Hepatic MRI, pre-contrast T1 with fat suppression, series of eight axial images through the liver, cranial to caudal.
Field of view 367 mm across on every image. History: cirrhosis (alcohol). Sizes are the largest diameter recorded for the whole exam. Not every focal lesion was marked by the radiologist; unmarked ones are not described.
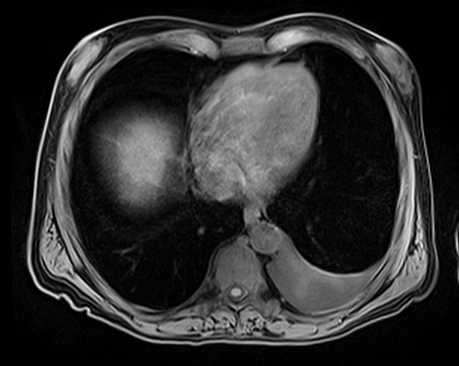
Image 1
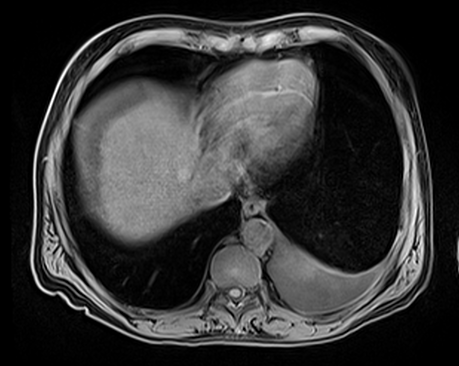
Image 2: A 16 mm segment VIII nodule has high signal on pre-contrast T1.
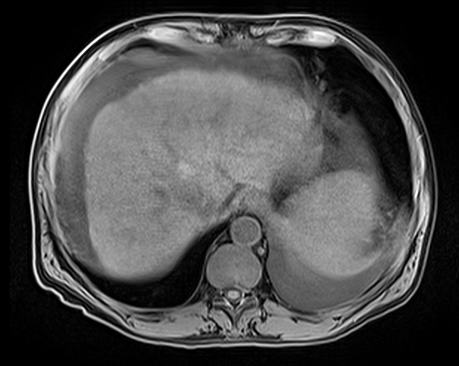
Image 3: A nodule of 28 mm in segment VIII is hypointense on pre-contrast T1. A 24 mm segment VIII nodule is hyperintense on pre-contrast T1.
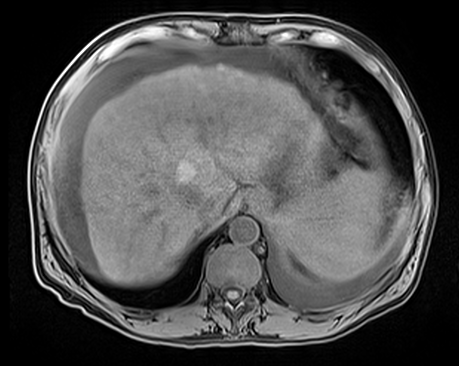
Image 4: The 24 mm nodule in segment VIII is seen again. The 28 mm nodule in segment VIII is seen again.
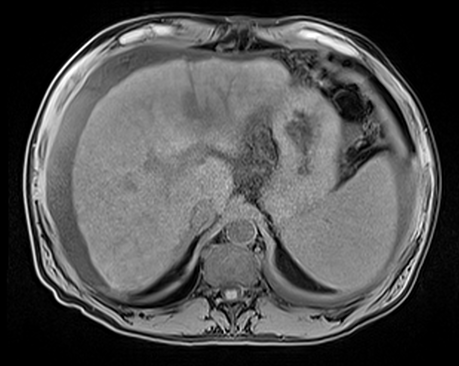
Image 5
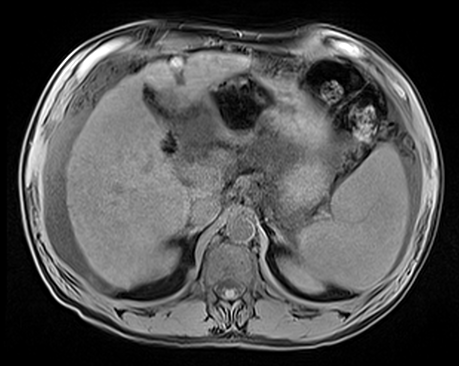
Image 6
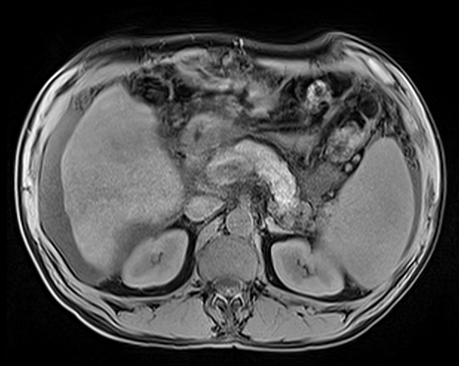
Image 7
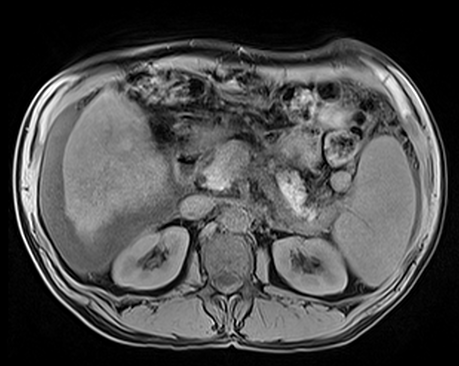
Image 8: An 18 mm nodule in segment V is slightly brighter than the liver on pre-contrast T1.
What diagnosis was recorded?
Marked on the whole exam (four): 24 mm nodule in segment VIII, LR-5, biopsy-proven HCC; nodule of 16 mm in segment VIII, LR-5, HCC by imaging; 28 mm nodule in segment VIII, LR-5, biopsy-proven HCC; nodule of 18 mm in segment V, LR-5, HCC by imaging. Multiple tumors, beyond early stage by the Barcelona criteria. Background liver as recorded for the exam: moderate cirrhotic distortion, a nodular contour and varices as a sign of portal hypertension.